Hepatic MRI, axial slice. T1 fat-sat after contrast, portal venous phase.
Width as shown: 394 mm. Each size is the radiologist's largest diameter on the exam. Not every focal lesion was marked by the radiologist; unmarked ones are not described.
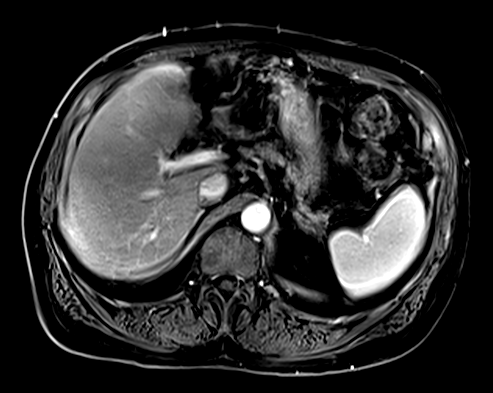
Findings: Nodule of 9 mm in segment 8. It has nearly the same signal as the liver in the portal venous phase and shows no capsule. This slice passes off its center. The radiologist also recorded washout in the portal venous phase, which is at most subtle on this image.
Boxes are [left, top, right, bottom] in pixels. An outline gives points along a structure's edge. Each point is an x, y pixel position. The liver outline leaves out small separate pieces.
Bounding box of the nodule: [116, 191, 121, 198].
The liver's border passes through 163,66 177,66 179,68 183,68 185,66 191,67 187,77 187,83 185,85 185,94 188,102 187,124 184,127 184,132 179,141 179,145 171,153 169,153 166,144 162,140 159,140 154,145 154,158 156,160 156,171 159,174 159,179 165,180 182,172 197,171 205,166 213,164 223,164 225,166 210,168 203,175 195,189 196,202 201,208 201,212 182,238 158,262 143,268 118,268 90,251 79,240 72,229 72,192 74,190 75,167 79,157 79,149 97,115 116,93 140,75.